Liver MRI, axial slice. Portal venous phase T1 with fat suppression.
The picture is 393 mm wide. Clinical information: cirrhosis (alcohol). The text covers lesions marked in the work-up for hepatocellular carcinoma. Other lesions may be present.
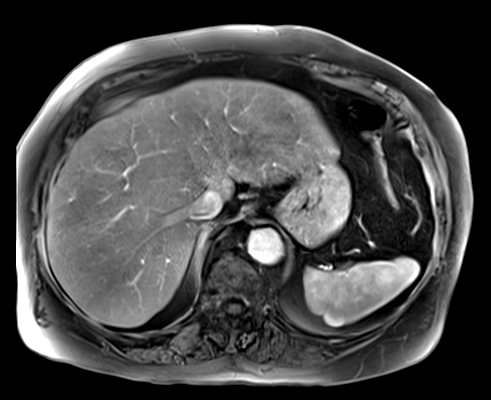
Reading: A 57 mm observation in segment 8 is seen. It is darker than the liver in the portal venous phase (washout) and has an enhancing capsule. This slice passes off its center.
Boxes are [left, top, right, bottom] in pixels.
The observation lies within [95, 147, 135, 172].
Impression: On the whole exam it was read as LR-5 (definitely HCC). HCC by imaging criteria.